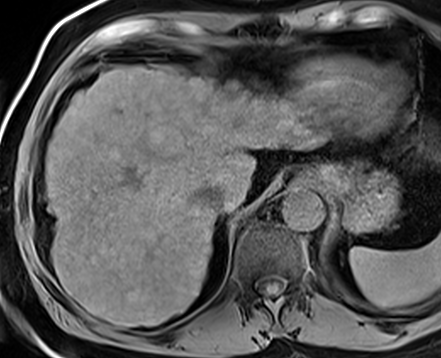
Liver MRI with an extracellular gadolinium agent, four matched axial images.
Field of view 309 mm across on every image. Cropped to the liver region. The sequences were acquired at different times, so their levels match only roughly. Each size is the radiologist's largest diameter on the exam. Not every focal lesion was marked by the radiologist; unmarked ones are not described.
1. Unenhanced T1 fat-sat. A 3.1 cm lesion in segment IV has nearly the same signal as the liver on pre-contrast T1.
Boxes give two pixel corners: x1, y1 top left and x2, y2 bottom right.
The lesion in segment IV lies within x1=148 y1=123 x2=185 y2=156.
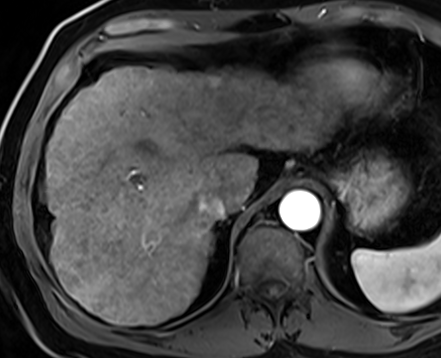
2. T1 fat-sat after contrast, arterial phase. The lesion in segment IV is brighter than the liver in the arterial phase. Bounding box of the lesion in segment IV: x1=155 y1=123 x2=185 y2=155.
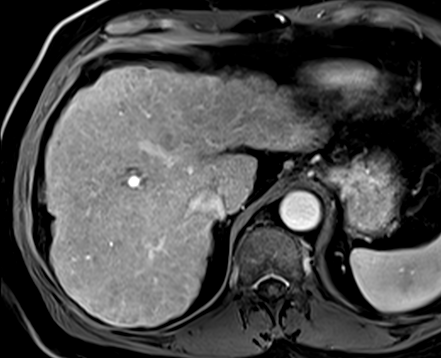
3. Fat-suppressed T1, portal venous phase. The lesion in segment IV is darker than the liver in the portal venous phase (washout). Bounding box of the lesion in segment IV: x1=157 y1=126 x2=183 y2=151.
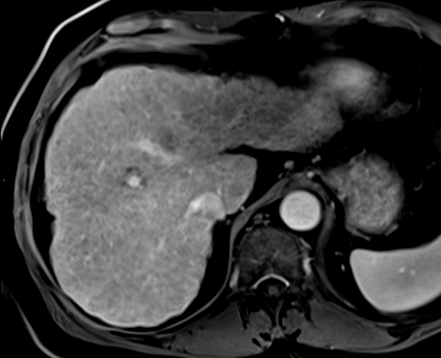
4. T1 fat-sat after contrast, delayed phase. The lesion in segment IV shows washout in the delayed phase. The lesion in segment IV lies within x1=155 y1=126 x2=181 y2=154.
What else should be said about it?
The radiologist also recorded an enhancing capsule. These views pass off its widest part.
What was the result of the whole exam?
3.1 cm lesion in segment IV. Major LI-RADS features recorded: arterial phase hyperenhancement, washout and an enhancing capsule. Further features on the exam: fat in the lesion. LI-RADS category LR-5 (definitely HCC). Diagnosed as hepatocellular carcinoma on imaging. Also in view: a 1.0 cm lesion in segment II (LR-3, presumed dysplastic nodule).